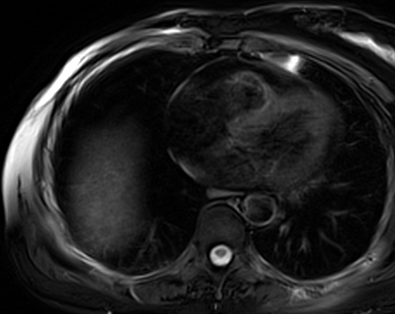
Liver MRI with an extracellular gadolinium agent, seven matched axial images.
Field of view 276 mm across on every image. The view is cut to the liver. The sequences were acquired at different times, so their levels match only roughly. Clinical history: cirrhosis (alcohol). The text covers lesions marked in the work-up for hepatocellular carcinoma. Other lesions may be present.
Image 1 of 7: T2 with fat suppression. A lesion of 14 mm in segment 7 is mildly hyperintense on T2.
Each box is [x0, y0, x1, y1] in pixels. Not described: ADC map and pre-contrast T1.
The lesion lies within [79, 184, 85, 195].
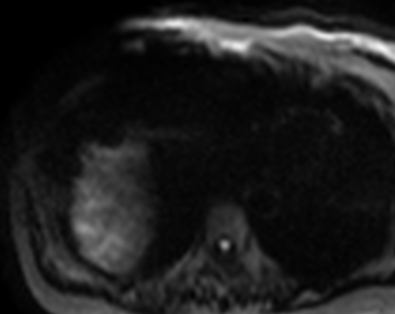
Image 2 of 7: DWI at high b-value. The lesion has no correlate on high b-value diffusion.
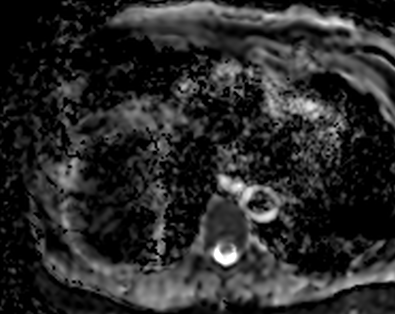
Image 3 of 7: ADC map.
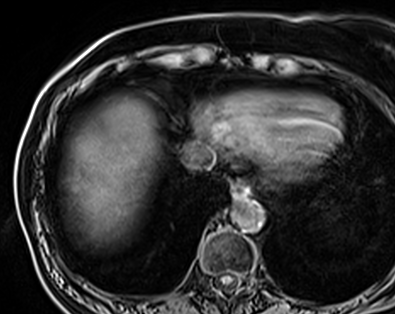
Image 4 of 7: Unenhanced T1 fat-sat.
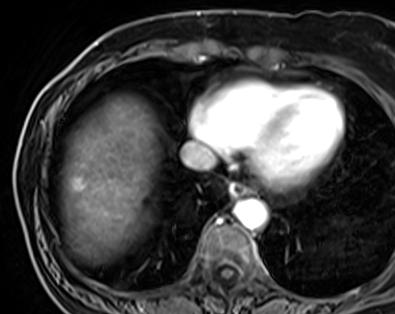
Image 5 of 7: T1 fat-sat after contrast, arterial phase. The lesion is hyperenhancing in the arterial phase. The lesion lies within [73, 178, 84, 190].
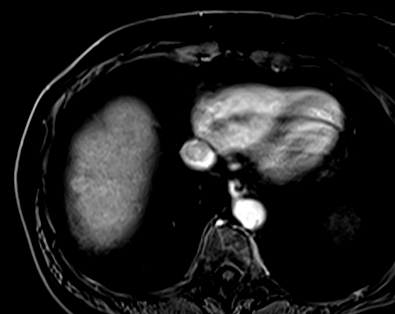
Image 6 of 7: Portal venous phase T1 with fat suppression. The lesion has nearly the same signal as the liver in the portal venous phase. Bounding box of the lesion: [72, 178, 83, 192].
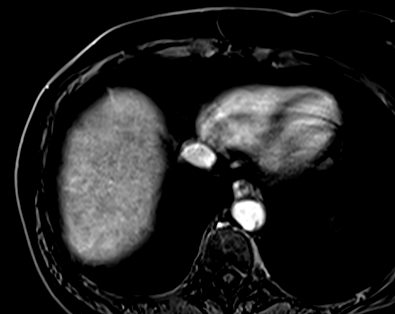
Image 7 of 7: T1 fat-sat after contrast, delayed phase. The lesion is about isointense to the liver in the delayed phase and is bordered by an enhancing capsule. The lesion lies within [70, 178, 86, 192].
Reading: Washout was recorded for this lesion and is subtle at most on these images.
Summary: Lesion of 14 mm in segment 7. Major LI-RADS features recorded: arterial phase hyperenhancement, washout and an enhancing capsule. LI-RADS category LR-5 (definitely HCC). HCC by imaging criteria.